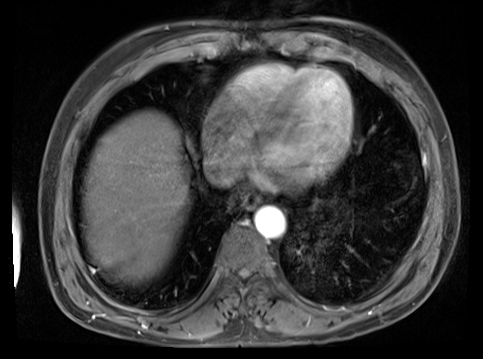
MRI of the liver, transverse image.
Arterial phase T1 with fat suppression.
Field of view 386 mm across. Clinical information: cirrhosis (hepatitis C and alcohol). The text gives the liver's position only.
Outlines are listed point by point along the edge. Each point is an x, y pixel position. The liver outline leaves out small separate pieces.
Liver outline: (146, 113) (163, 115) (174, 127) (184, 166) (185, 206) (171, 244) (170, 251) (163, 263) (151, 275) (134, 278) (124, 276) (112, 270) (95, 252) (88, 235) (87, 187) (89, 172) (99, 143) (118, 126) (135, 116).